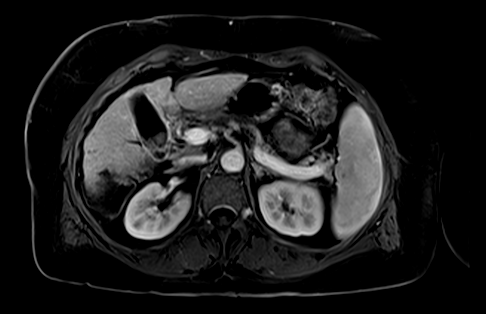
Liver MRI, axial slice.
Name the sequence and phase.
T1 fat-sat after contrast, portal venous phase.
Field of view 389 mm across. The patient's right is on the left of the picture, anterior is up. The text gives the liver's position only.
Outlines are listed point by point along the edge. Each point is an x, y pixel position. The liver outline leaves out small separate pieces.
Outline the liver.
The liver's border passes through (215, 77) (245, 77) (238, 85) (230, 88) (221, 98) (205, 106) (187, 107) (181, 103) (179, 98) (175, 97) (174, 114) (168, 113) (160, 107) (147, 91) (136, 91) (129, 98) (129, 110) (134, 121) (136, 140) (142, 146) (146, 156) (146, 164) (135, 174) (128, 175) (126, 177) (110, 174) (105, 171) (101, 174) (95, 175) (87, 171) (86, 142) (99, 120) (126, 93) (129, 93) (133, 89) (144, 84) (150, 84) (169, 78) (168, 91) (174, 96) (178, 87) (188, 80).